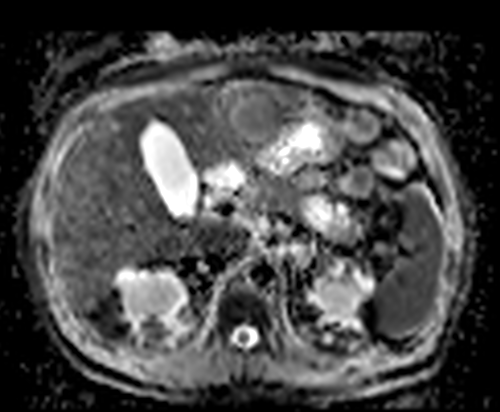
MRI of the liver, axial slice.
ADC map.
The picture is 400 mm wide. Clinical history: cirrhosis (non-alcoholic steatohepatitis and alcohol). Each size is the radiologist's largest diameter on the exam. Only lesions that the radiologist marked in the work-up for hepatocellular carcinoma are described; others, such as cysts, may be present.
Findings: There is a mass of 42 mm in segment III. It is visible on the ADC map.
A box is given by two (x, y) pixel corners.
The mass lies within (234, 97)-(274, 133).